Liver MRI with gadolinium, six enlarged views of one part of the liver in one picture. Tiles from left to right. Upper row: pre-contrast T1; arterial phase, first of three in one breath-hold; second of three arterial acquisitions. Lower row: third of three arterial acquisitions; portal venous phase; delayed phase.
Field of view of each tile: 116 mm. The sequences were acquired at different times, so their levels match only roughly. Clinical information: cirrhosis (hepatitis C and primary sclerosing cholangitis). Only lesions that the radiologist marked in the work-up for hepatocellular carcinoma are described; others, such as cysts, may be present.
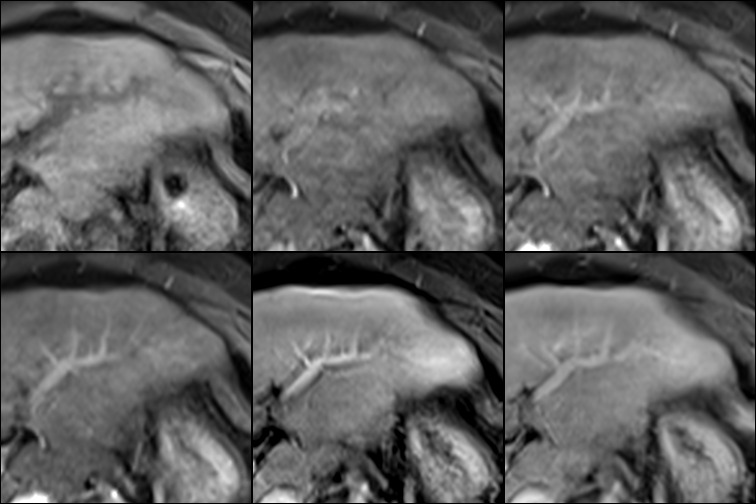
Summary: No hepatocellular carcinoma was diagnosed in this patient.